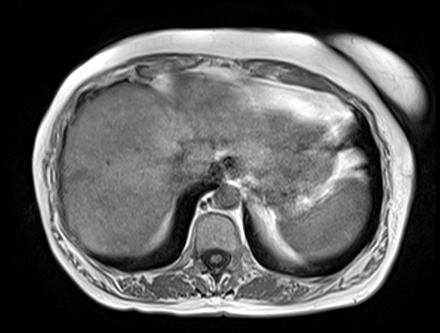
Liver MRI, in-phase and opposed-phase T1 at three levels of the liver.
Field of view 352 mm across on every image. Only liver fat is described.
Image 1 of 6: In-phase T1.
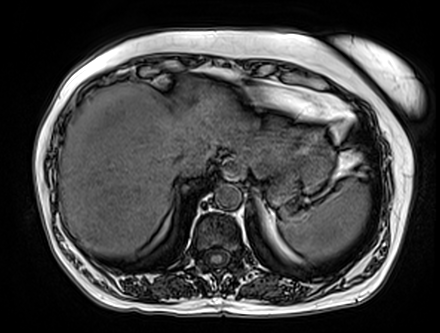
Image 2 of 6: T1 out-of-phase.
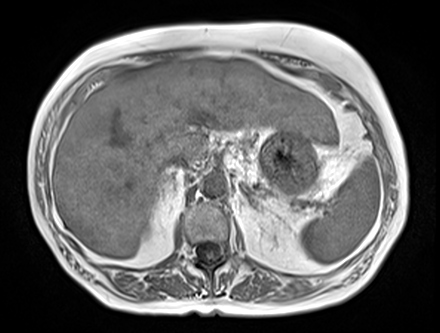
Image 3 of 6: In-phase T1.
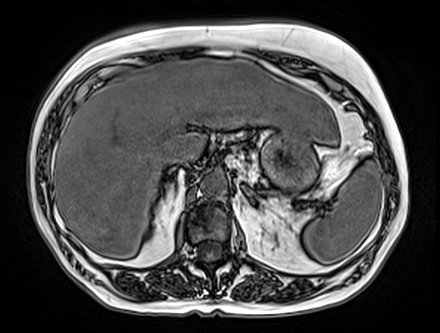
Image 4 of 6: Opposed-phase T1.
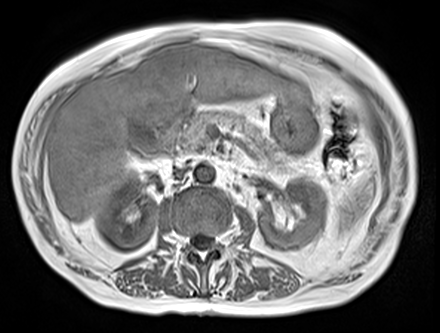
Image 5 of 6: In-phase T1.
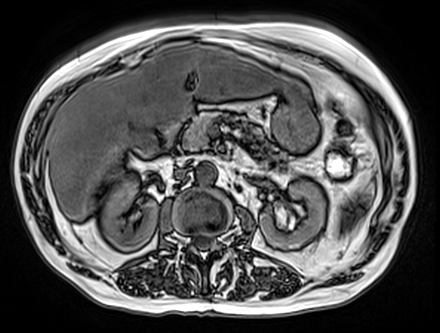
Image 6 of 6: T1 out-of-phase.
Liver signal drops from in-phase to opposed-phase. Steatosis, grade 1 on a scale of 0 to 3.